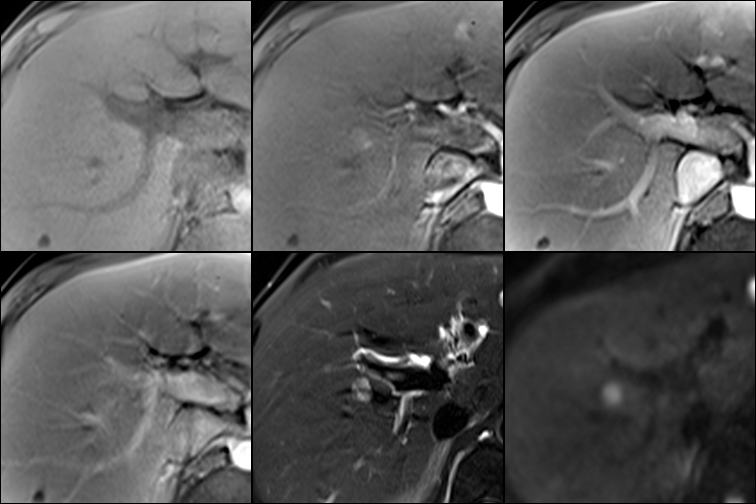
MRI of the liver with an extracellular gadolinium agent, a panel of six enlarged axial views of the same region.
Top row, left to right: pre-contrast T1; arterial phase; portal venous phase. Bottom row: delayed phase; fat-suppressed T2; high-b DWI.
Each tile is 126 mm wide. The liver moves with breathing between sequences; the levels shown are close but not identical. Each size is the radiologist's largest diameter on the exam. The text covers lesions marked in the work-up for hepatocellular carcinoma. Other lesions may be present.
Findings: There is a 14 mm lesion in segment V. It is about isointense to the liver on pre-contrast T1. It is hyperenhancing in the arterial phase. It is partly darker than the liver in the portal venous phase (subtle washout) and shows no capsule. It shows subtle washout in the delayed phase. It is hyperintense on T2. It is markedly hyperintense on high b-value diffusion.
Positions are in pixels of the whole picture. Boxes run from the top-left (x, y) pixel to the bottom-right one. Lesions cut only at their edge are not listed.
On the portal venous phase tile, the lesion in segment V lies within (607, 131) to (620, 144).
Conclusion: 14 mm segment V lesion. LI-RADS category LR-5 (definitely HCC). Diagnosed as hepatocellular carcinoma on imaging. Another marked finding is a 12 mm lesion in segment II (LR-5, HCC by imaging).